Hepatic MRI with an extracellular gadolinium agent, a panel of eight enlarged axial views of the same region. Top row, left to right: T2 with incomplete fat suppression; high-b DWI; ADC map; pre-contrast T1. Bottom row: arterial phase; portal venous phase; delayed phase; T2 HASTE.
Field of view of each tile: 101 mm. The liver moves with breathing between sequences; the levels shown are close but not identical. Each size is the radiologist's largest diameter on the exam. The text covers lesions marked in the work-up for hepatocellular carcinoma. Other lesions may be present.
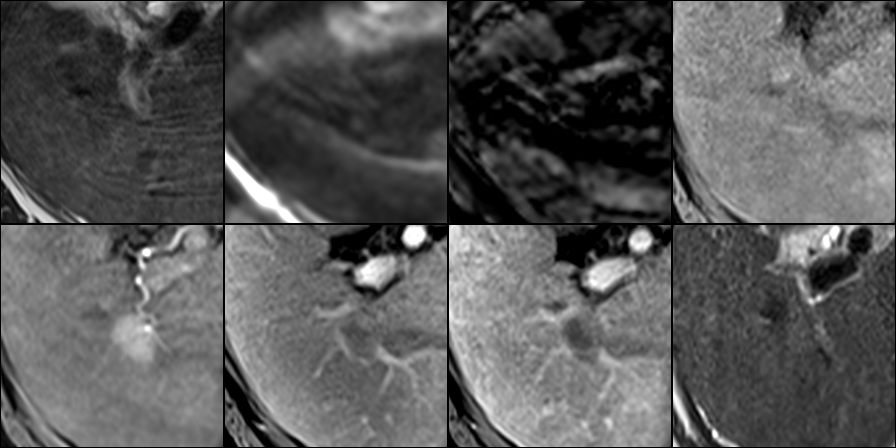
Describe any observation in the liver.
This image shows a lesion of 2.9 cm in segment 7. It is hyperenhancing in the arterial phase. It washes out in the portal venous phase and is bordered by an enhancing capsule. It is darker than the liver in the delayed phase (washout). It cannot be told from the liver on high b-value diffusion or on pre-contrast T1.
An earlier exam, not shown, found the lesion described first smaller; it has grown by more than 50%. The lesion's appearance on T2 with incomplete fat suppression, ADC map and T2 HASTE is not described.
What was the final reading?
2.9 cm segment 7 lesion. Major LI-RADS features recorded: arterial phase hyperenhancement, washout, an enhancing capsule and threshold growth. LR-5 (definitely HCC). Diagnosed as hepatocellular carcinoma on imaging.